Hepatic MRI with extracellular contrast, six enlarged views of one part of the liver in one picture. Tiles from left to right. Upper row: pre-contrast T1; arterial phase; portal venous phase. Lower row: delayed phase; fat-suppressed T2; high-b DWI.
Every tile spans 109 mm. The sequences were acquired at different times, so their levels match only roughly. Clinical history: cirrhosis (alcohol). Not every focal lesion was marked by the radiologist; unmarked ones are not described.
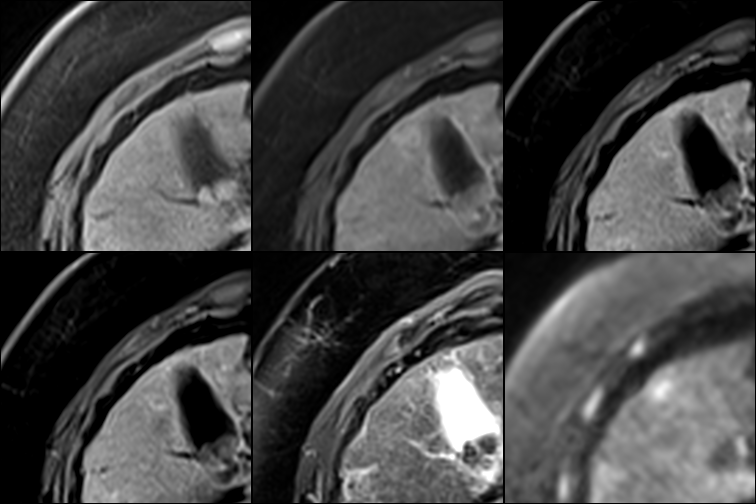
Findings: This image shows a 1.3 cm segment 5 lesion. It enhances more than the liver in the arterial phase. It is slightly brighter than the liver on T2. It is hyperintense on high b-value diffusion. It cannot be told from the liver on pre-contrast T1, in the portal venous phase or in the delayed phase.
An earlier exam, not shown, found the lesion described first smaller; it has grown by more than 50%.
Summary: 1.3 cm lesion in segment 5. LI-RADS category LR-4 (probably HCC). The major features alone would give LR-5; the radiologist chose one step lower. Biopsy: well differentiated hepatocellular carcinoma.